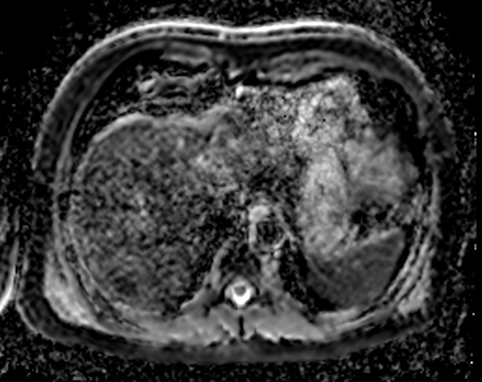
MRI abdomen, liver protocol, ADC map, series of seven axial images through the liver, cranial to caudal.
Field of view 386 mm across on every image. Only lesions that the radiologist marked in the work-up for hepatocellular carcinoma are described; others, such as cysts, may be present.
1.
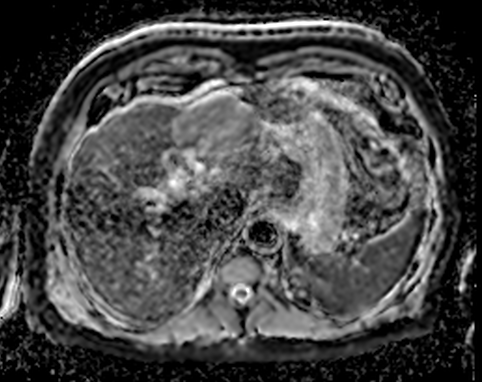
2. An observation of 62 mm in segments 2 and 3 can be seen on the ADC map.
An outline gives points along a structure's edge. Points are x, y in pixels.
Outline of the observation: 215,99 231,99 250,112 253,115 253,124 248,132 238,142 225,150 208,150 180,139 176,131 176,120 178,117 197,106.
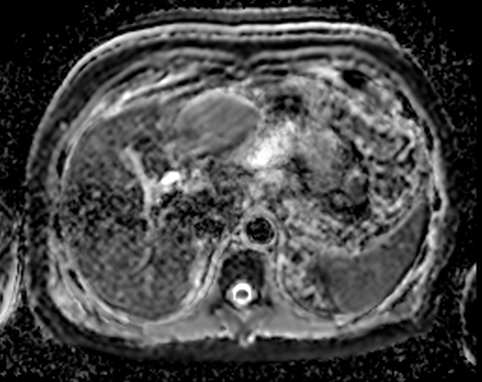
3. The observation is seen again. The outline of the observation runs through 210,99 231,99 257,112 253,133 232,152 225,155 195,152 184,148 178,142 180,123 187,110.
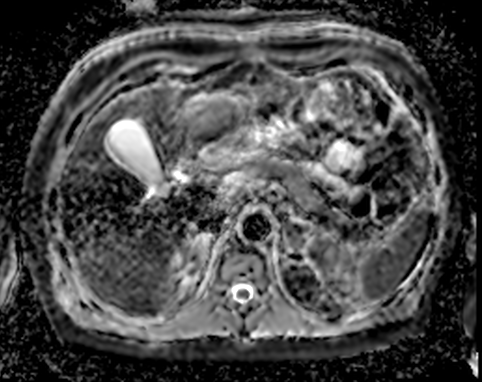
4. The observation is seen again. Outline of the observation: 207,100 227,101 231,108 231,123 227,127 223,127 210,135 195,135 189,129 189,112 191,110 191,106 197,102 203,102.
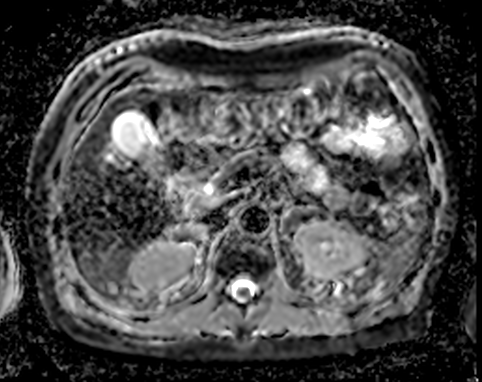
5.
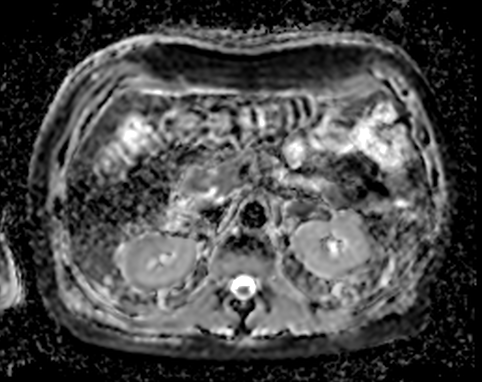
6.
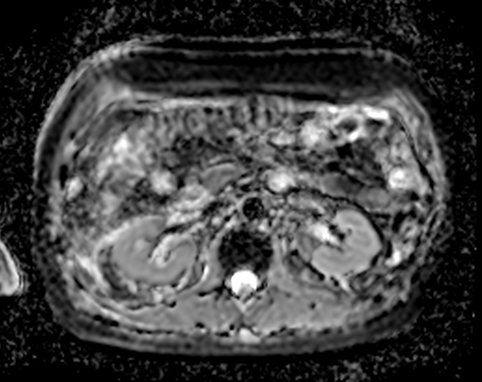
7.
- Impression: One lesion marked on this exam: 62 mm observation in segments 2 and 3, LR-5, HCC by imaging. Recorded pattern: single tumor; Barcelona criteria: early stage. Background: cirrhosis. The radiologist recorded mild cirrhotic distortion and varices as a sign of portal hypertension.